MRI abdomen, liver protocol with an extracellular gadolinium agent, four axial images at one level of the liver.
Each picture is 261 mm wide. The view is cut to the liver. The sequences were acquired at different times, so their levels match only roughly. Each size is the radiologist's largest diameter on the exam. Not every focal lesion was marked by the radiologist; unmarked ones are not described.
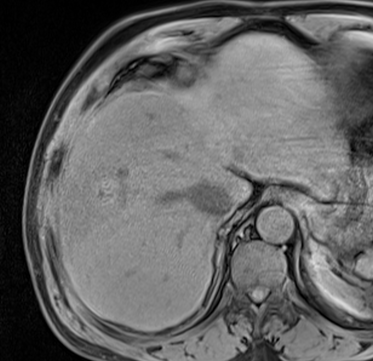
(1/4) Unenhanced T1 fat-sat. A 2.1 cm nodule in segment VIII is about isointense to the liver on pre-contrast T1.
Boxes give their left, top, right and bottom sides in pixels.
Position of the 21 mm nodule in segment VIII: left=62, top=201, right=84, bottom=222.
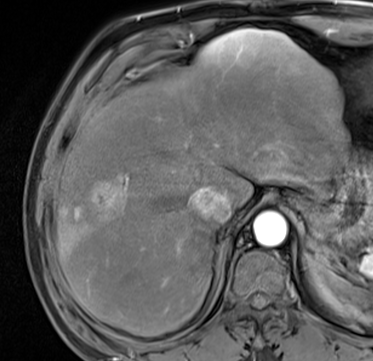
(2/4) T1 fat-sat after contrast, arterial phase. The 21 mm nodule in segment VIII is brighter than the liver in the arterial phase. Position of the 21 mm nodule in segment VIII: left=63, top=200, right=86, bottom=226.
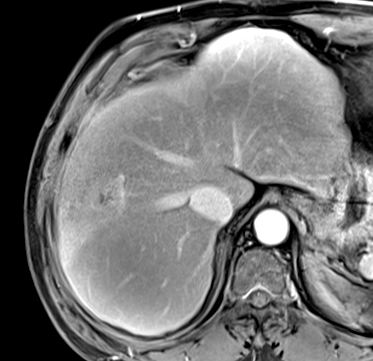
(3/4) Portal venous phase T1 with fat suppression. The 21 mm nodule in segment VIII shows subtle washout in the portal venous phase. Position of the 21 mm nodule in segment VIII: left=63, top=198, right=86, bottom=225.
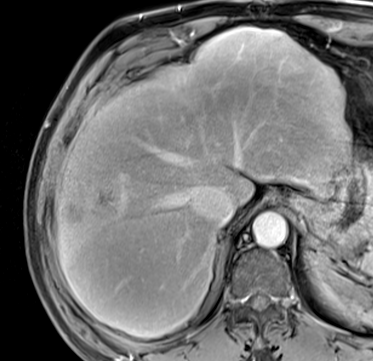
(4/4) Fat-suppressed T1, delayed phase. The 21 mm nodule in segment VIII washes out in the delayed phase. Bounding box of the 21 mm nodule in segment VIII: left=59, top=201, right=84, bottom=225.
Reading: The radiologist also recorded an enhancing capsule.
Impression: 2.1 cm nodule in segment VIII. LI-RADS category LR-5 (definitely HCC). HCC by imaging criteria. A further 3.7 cm mass in segment VIII is also in view (LR-5, biopsy-proven HCC).